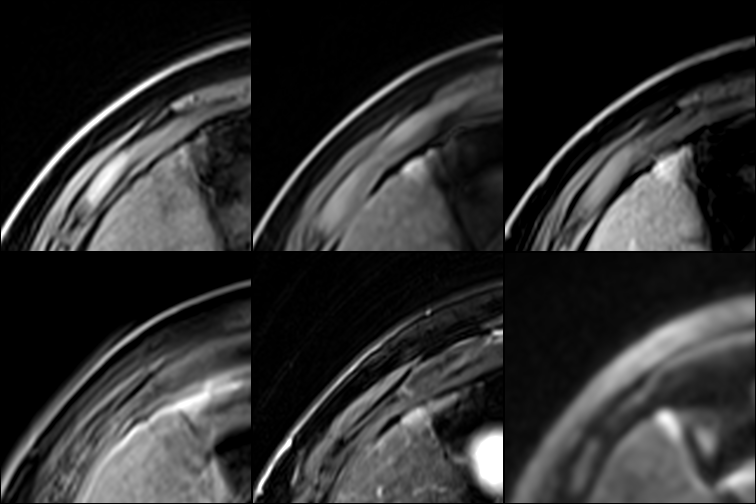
MRI abdomen, liver protocol with an extracellular gadolinium agent, a panel of six enlarged axial views of the same region.
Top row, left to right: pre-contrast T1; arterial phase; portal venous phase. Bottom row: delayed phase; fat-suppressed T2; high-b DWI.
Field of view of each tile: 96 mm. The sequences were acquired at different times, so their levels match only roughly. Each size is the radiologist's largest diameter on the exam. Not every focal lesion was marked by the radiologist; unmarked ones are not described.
FINDINGS: A nodule of 1.2 cm in segment 5 is seen. It is hyperenhancing in the arterial phase. It is brighter than the liver in the portal venous phase and shows no capsule. It is brighter than the liver in the delayed phase. It has high signal on T2. It is brighter than the liver on high b-value diffusion. It has no correlate on pre-contrast T1. The radiologist also recorded washout in the portal venous phase, which is hard to see on these views.
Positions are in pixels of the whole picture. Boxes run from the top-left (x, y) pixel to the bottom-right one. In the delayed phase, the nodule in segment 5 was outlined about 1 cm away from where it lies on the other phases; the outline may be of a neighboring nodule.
Position of the nodule on the portal venous phase tile: (654, 157) to (677, 184).
Impression: 1.2 cm nodule in segment 5. Major features: arterial phase hyperenhancement and washout. LI-RADS category LR-5 (definitely HCC). Diagnosed as hepatocellular carcinoma on imaging.